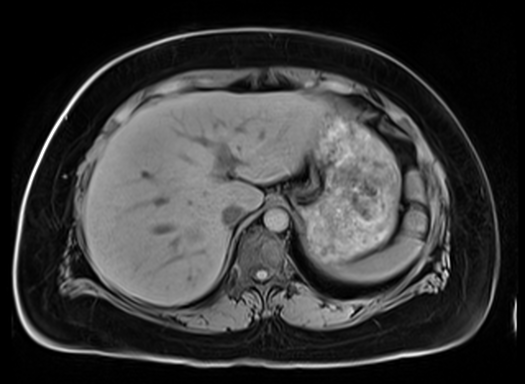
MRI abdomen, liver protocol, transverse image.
Pre-contrast T1 with fat suppression.
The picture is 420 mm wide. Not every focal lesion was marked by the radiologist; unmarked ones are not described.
21 mm nodule in segment 7. It is hypointense on pre-contrast T1.
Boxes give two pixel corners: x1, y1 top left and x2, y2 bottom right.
Position of the nodule: x1=184 y1=225 x2=204 y2=243. Reading of the full exam: LR-5, definitely HCC. Tissue diagnosis: well differentiated HCC.